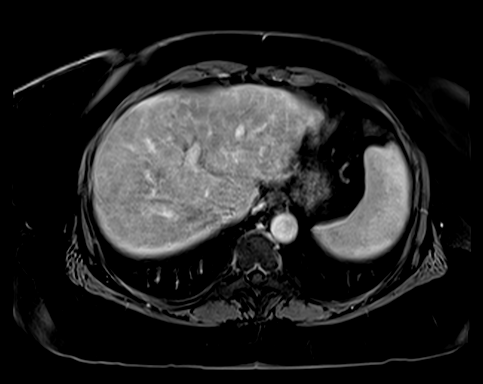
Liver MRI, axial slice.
T1 fat-sat after contrast, portal venous phase.
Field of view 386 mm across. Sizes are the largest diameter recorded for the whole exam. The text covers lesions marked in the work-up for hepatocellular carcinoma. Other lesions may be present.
IMPRESSION: No hepatocellular carcinoma was diagnosed in this patient. Known cirrhosis.